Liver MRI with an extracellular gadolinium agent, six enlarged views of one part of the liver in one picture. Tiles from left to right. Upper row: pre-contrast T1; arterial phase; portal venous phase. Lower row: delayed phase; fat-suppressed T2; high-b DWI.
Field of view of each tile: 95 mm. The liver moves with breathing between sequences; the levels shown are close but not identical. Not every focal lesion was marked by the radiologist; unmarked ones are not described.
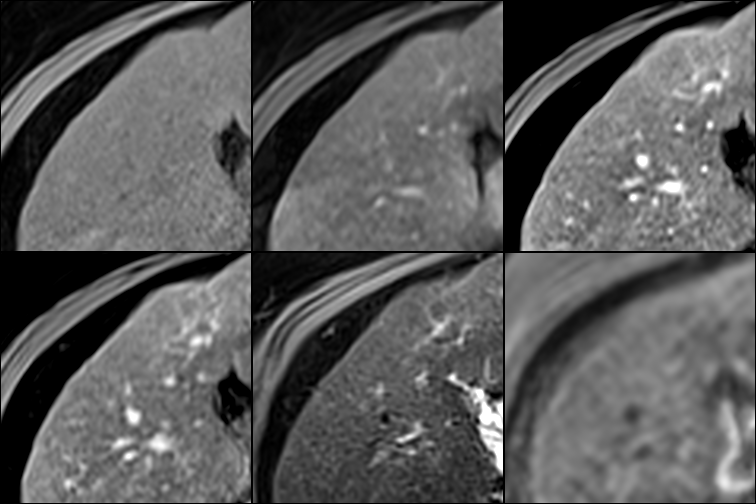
This patient had no HCC. Background: cirrhosis.